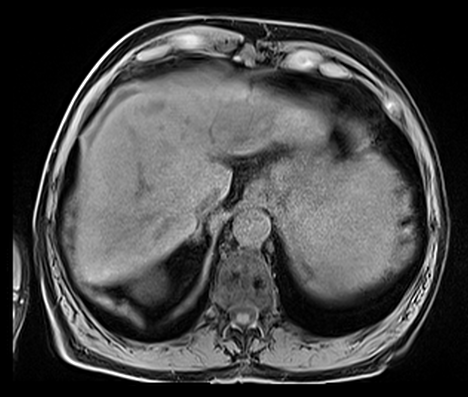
MRI abdomen, liver protocol, axial image.
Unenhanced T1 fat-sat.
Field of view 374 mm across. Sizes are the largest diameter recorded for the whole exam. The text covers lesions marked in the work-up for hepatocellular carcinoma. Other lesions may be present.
Conclusion: No hepatocellular carcinoma was diagnosed in this patient. Known cirrhosis.